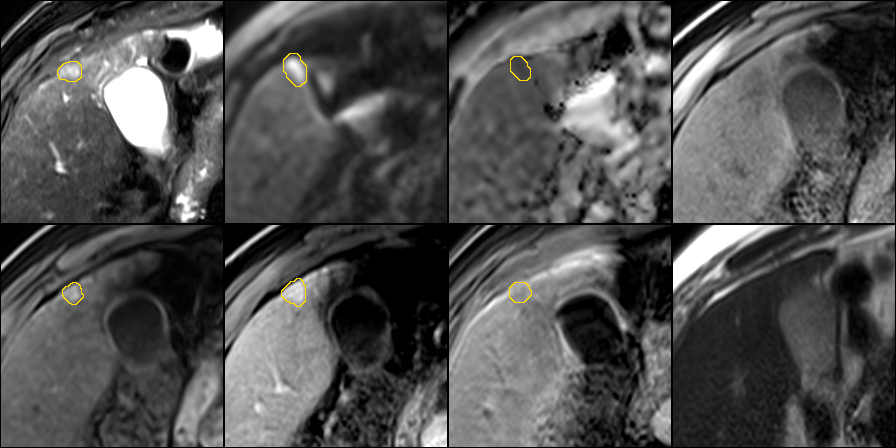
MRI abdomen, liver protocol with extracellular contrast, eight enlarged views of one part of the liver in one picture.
Tiles from left to right. Upper row: fat-suppressed T2; high-b DWI; ADC map; pre-contrast T1. Lower row: arterial phase; portal venous phase; delayed phase; T2 HASTE.
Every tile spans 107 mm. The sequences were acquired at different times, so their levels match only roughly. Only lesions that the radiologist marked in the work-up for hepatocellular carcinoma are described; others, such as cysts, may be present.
A lesion of 1.2 cm in segment 5 is seen. It is slightly brighter than the liver on T2. It is brighter than the liver on high b-value diffusion. It can be seen on the ADC map. It is hyperenhancing in the arterial phase. It is brighter than the liver in the portal venous phase and shows no capsule. It has nearly the same signal as the liver in the delayed phase. It has no correlate on pre-contrast T1. Washout in the portal venous phase was recorded for this lesion but is not obvious on these views.
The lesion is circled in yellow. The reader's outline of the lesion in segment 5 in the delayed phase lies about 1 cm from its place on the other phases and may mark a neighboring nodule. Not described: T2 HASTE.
Major LI-RADS features recorded: arterial phase hyperenhancement and washout. LI-RADS category LR-5 (definitely HCC). HCC by imaging criteria.